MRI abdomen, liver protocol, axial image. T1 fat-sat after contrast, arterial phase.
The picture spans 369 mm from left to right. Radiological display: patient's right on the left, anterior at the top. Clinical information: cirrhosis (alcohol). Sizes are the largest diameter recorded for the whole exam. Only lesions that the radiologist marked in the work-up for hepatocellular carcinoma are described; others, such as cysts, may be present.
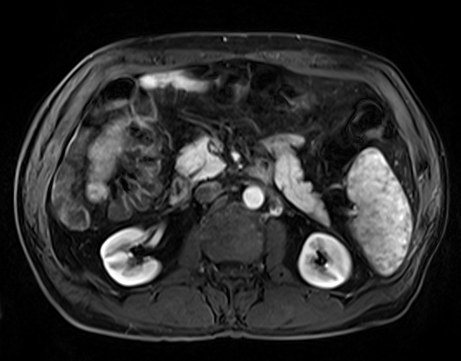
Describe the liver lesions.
23 mm segment 6 observation. It enhances more than the liver in the arterial phase.
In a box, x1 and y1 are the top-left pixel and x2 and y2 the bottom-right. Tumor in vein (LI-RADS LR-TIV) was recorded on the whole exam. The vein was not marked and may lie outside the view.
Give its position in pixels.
Bounding box of the observation: x1=87 y1=183 x2=107 y2=200.